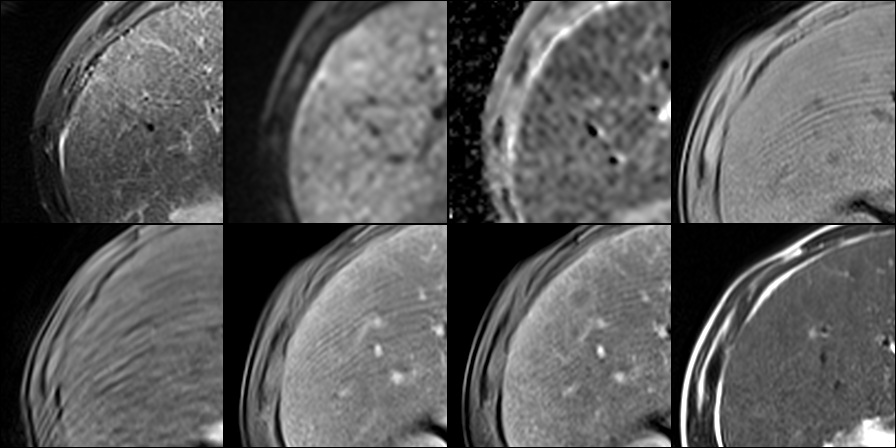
MRI of the liver with gadolinium, eight enlarged views of one part of the liver in one picture.
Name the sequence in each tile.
Top row, left to right: fat-suppressed T2; high-b DWI; ADC map; pre-contrast T1. Bottom row: arterial phase; portal venous phase; delayed phase; T2 HASTE.
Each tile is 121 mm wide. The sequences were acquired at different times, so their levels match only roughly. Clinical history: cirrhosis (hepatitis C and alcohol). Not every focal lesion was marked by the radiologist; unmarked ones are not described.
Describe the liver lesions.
There is a 22 mm segment 5 lesion. It is mildly hyperintense on T2. It is mildly hyperintense on high b-value diffusion. It has a lower ADC than the liver. It shows arterial phase hyperenhancement. It is about isointense to the liver in the portal venous phase and has an enhancing capsule. It is partly darker than the liver in the delayed phase (subtle washout). It is not visible on pre-contrast T1. These views pass off its widest part.
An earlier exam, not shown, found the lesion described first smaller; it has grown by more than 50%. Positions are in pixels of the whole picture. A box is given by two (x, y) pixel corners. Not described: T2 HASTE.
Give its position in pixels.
Position of the lesion on the high-b DWI tile: (349, 63)-(367, 83).
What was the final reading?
Lesion of 22 mm in segment 5. Major features: arterial phase hyperenhancement, washout, an enhancing capsule and threshold growth. LR-5, definitely HCC. Biopsy showed poorly differentiated hepatocellular carcinoma.